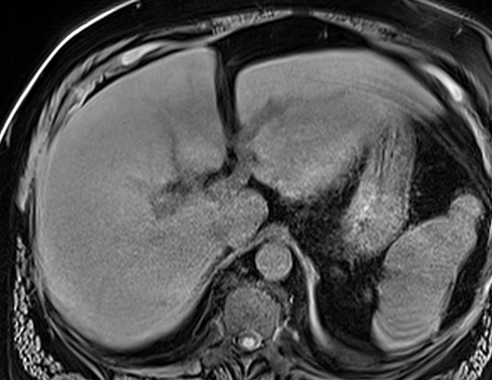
MRI abdomen, liver protocol with an extracellular gadolinium agent, seven axial images at one level of the liver.
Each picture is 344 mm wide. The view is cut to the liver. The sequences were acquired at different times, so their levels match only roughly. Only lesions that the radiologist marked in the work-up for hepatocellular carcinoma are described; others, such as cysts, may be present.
1. Fat-suppressed T1 before contrast.
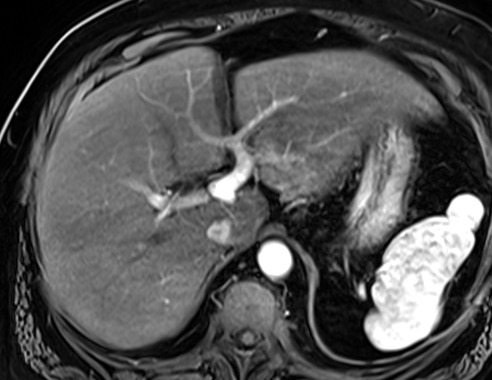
2. T1 fat-sat after contrast, arterial phase.
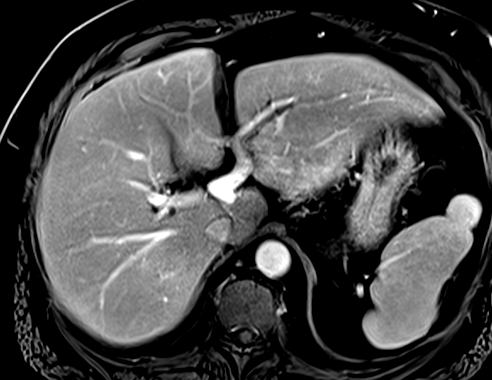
3. T1 fat-sat after contrast, portal venous phase.
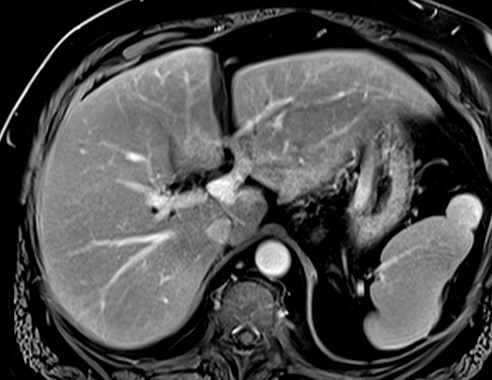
4. Fat-suppressed T1, delayed phase.
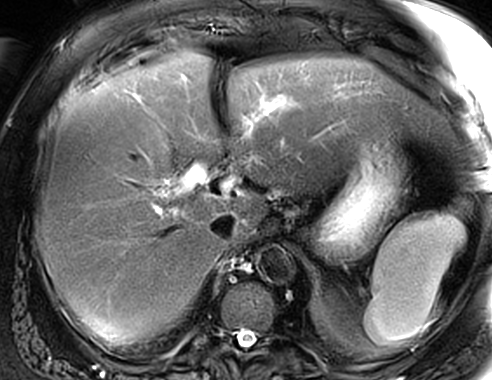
5. T2 with fat suppression.
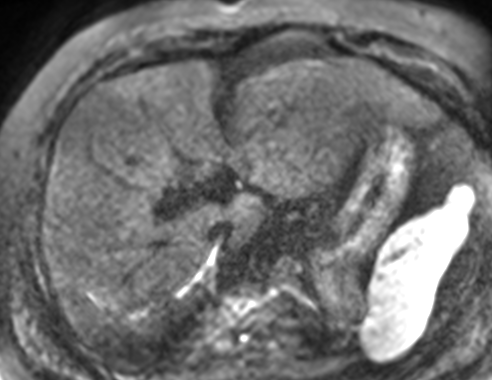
6. Diffusion-weighted, high b-value (b = 800).
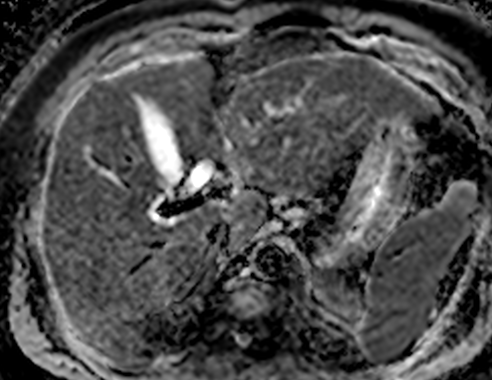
7. Apparent diffusion coefficient map.
Conclusion: No HCC was found on this exam. No cirrhosis was recorded.